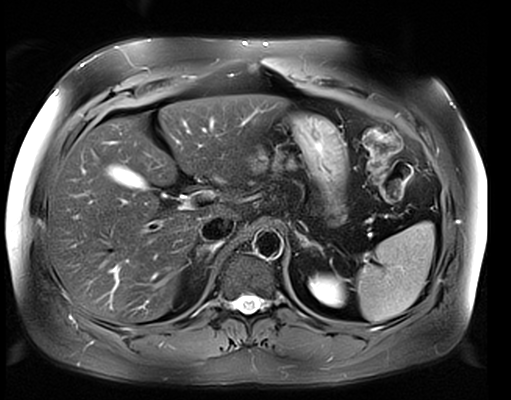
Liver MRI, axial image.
T2 fat-sat.
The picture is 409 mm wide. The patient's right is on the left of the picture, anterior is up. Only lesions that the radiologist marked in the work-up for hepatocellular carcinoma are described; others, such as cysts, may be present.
- Impression: This patient had no HCC. Chronic liver disease without cirrhosis.
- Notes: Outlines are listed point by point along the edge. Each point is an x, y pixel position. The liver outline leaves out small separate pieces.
Liver outline: (142, 113) (146, 117) (146, 134) (152, 147) (174, 164) (172, 179) (168, 183) (158, 183) (129, 162) (117, 159) (106, 159) (100, 165) (100, 174) (104, 180) (122, 190) (150, 196) (156, 201) (155, 210) (146, 224) (146, 232) (148, 234) (156, 232) (169, 216) (182, 212) (195, 212) (212, 205) (219, 205) (238, 218) (234, 220) (224, 216) (212, 217) (203, 222) (197, 229) (183, 259) (169, 303) (150, 317) (131, 319) (128, 317) (114, 317) (94, 311) (86, 306) (70, 289) (53, 261) (53, 199) (62, 170) (87, 137) (111, 121) (130, 118). A separate part of the liver in this plane: (236, 96) (282, 98) (286, 99) (287, 102) (274, 115) (258, 139) (244, 154) (241, 168) (238, 170) (228, 170) (226, 172) (194, 175) (189, 170) (186, 170) (181, 164) (175, 148) (165, 134) (161, 125) (162, 111) (170, 105) (193, 101) (195, 99) (234, 98).